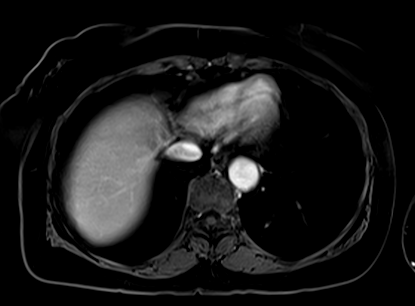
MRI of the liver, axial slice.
Portal venous phase T1 with fat suppression.
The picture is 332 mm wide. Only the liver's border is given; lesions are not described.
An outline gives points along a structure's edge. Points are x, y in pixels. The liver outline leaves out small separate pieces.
The liver's border passes through (145, 102) (162, 102) (169, 109) (187, 148) (175, 153) (165, 154) (158, 158) (147, 190) (146, 213) (140, 224) (128, 236) (116, 242) (98, 242) (96, 240) (89, 239) (81, 232) (77, 222) (72, 216) (65, 197) (65, 164) (68, 151) (78, 136) (94, 121) (112, 114) (126, 106).